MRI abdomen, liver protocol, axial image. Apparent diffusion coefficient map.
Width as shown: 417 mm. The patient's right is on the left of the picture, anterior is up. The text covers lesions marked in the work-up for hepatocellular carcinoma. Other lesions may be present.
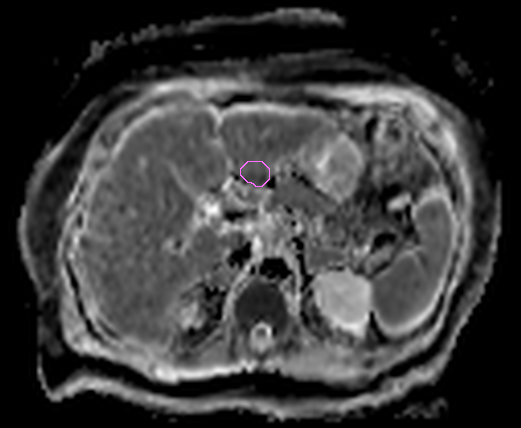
Findings: There is a lesion of 2.5 cm in segment III. It is visible on the ADC map.
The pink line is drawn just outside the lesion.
IMPRESSION: Reading of the full exam: LI-RADS category LR-5 (definitely HCC). HCC by imaging criteria.